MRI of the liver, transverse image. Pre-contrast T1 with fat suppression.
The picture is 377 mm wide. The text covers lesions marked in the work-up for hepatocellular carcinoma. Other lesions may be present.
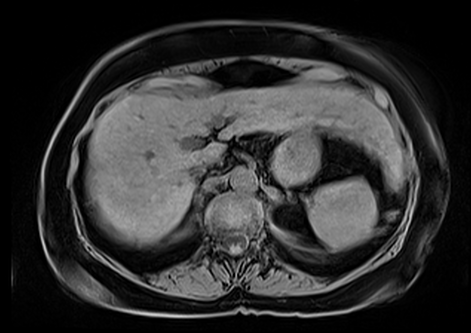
{"findings": "This image shows a 1.6 cm segment 8 observation. It has low signal on pre-contrast T1. This slice passes off its center.", "impression": "Recorded as hepatocellular carcinoma."}